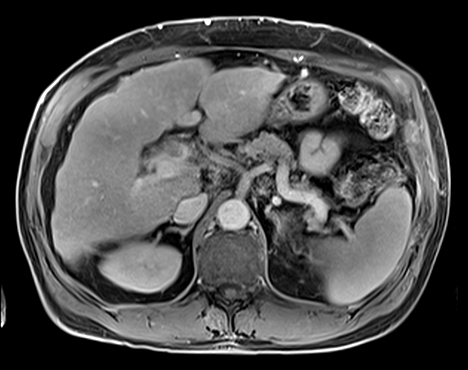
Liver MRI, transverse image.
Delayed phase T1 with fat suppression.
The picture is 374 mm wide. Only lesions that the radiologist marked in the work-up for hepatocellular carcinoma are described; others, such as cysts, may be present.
Findings: 1.6 cm lesion in segment 3. It does not wash out in the delayed phase and shows no capsule.
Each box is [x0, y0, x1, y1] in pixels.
Position of the lesion: [207, 103, 223, 116].
Impression: Reading of the full exam: LR-4, probably HCC. Biopsy: moderately differentiated hepatocellular carcinoma.